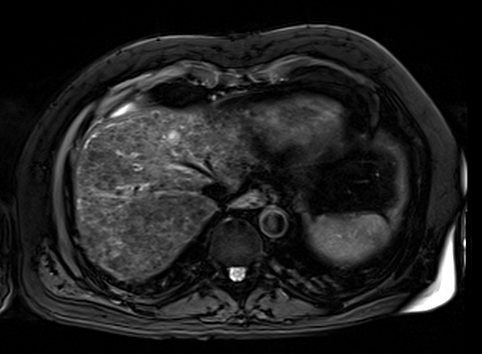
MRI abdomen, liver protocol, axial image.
T2 with fat suppression.
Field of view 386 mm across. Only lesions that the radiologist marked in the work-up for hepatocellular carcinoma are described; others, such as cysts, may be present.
There is a 12 mm observation in segment IV. It is brighter than the liver on T2.
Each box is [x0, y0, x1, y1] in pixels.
Bounding box of the observation: [167, 131, 180, 144].